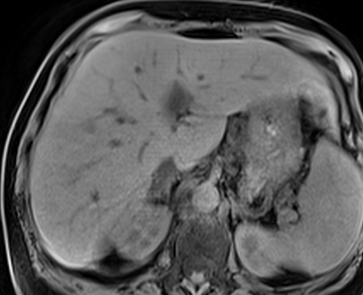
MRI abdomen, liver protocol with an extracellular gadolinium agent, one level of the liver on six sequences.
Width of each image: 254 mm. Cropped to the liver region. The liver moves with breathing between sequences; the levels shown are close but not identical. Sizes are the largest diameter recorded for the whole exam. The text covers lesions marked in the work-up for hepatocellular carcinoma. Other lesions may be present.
1. Pre-contrast T1 with fat suppression. A 12 mm segment VIII observation has low signal on pre-contrast T1.
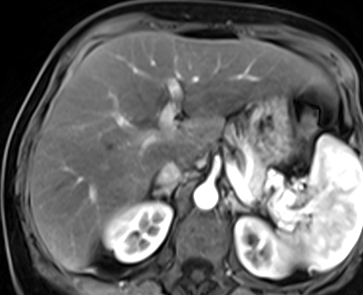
2. T1 fat-sat after contrast, arterial phase. The observation shows peripheral arterial enhancement.
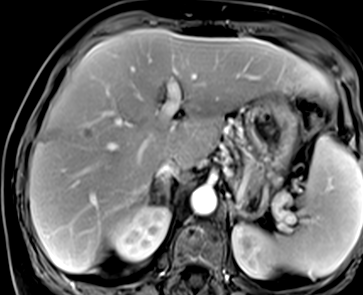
3. T1 fat-sat after contrast, portal venous phase. The observation is darker than the liver in the portal venous phase.
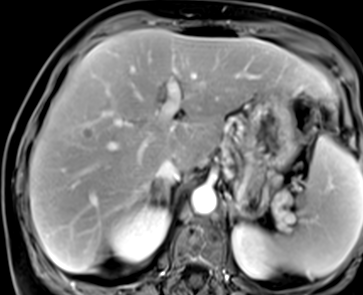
4. Delayed phase T1 with fat suppression. The observation is darker than the liver in the delayed phase.
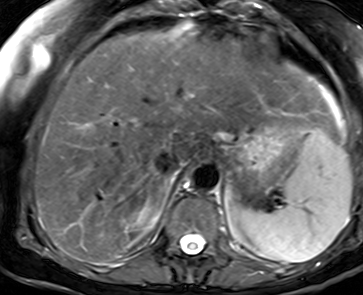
5. T2 fat-sat. The observation is slightly brighter than the liver on T2.
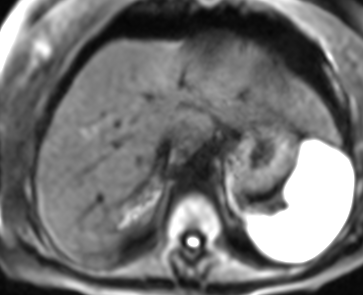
6. Diffusion-weighted, high b-value (b = 800 s/mm²). The observation is slightly brighter than the liver on high b-value diffusion.
The radiologist also recorded an enhancing capsule. Further features on the exam: fat in the lesion. LI-RADS category LR-4 (probably HCC). The major features alone give LR-3; ancillary features allow a step up to LR-4. Tissue diagnosis: moderately differentiated HCC.